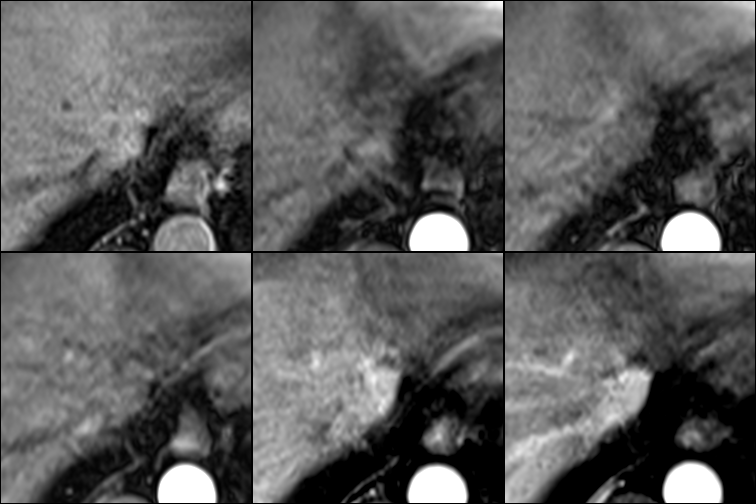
MRI abdomen, liver protocol with extracellular contrast, six enlarged views of one part of the liver in one picture.
Tiles from left to right. Upper row: pre-contrast T1; first of three arterial acquisitions; second of three arterial acquisitions. Lower row: third of three arterial acquisitions; portal venous phase; delayed phase.
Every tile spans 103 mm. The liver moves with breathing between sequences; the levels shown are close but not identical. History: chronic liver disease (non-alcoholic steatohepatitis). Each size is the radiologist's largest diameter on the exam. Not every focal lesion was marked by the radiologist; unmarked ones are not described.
No hepatocellular carcinoma was diagnosed in this patient.